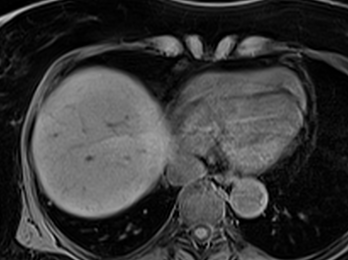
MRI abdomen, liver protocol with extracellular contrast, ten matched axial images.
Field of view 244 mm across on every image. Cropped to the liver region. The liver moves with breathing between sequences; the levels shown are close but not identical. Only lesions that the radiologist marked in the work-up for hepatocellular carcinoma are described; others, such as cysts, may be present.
(1/10) Fat-suppressed T1 before contrast.
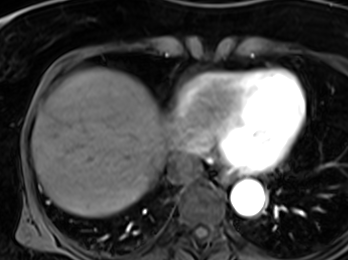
(2/10) Arterial phase, first of three in one breath-hold.
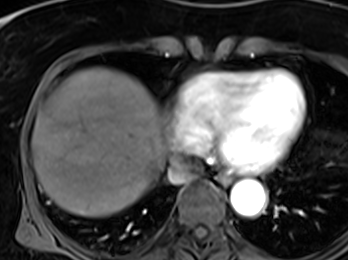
(3/10) Arterial phase, second of three in one breath-hold.
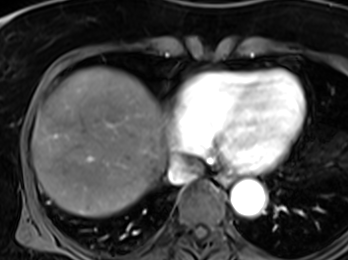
(4/10) Arterial phase, third of three in one breath-hold.
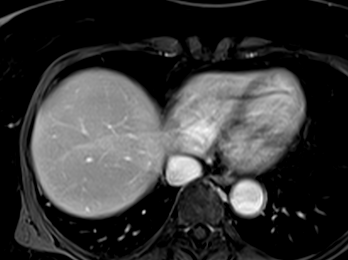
(5/10) Portal venous phase T1 with fat suppression.
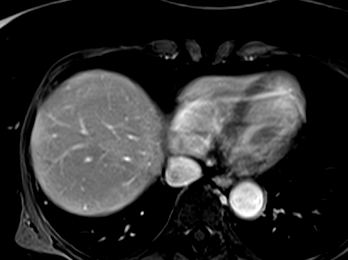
(6/10) Delayed phase T1 with fat suppression.
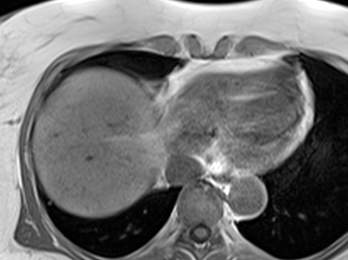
(7/10) T1 in-phase.
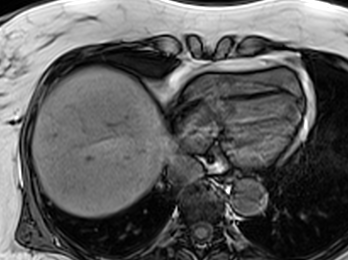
(8/10) T1 out-of-phase.
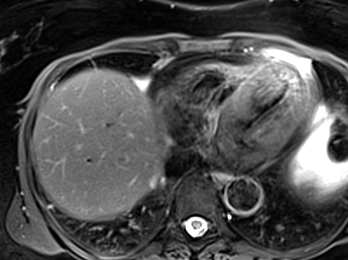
(9/10) T2 with fat suppression.
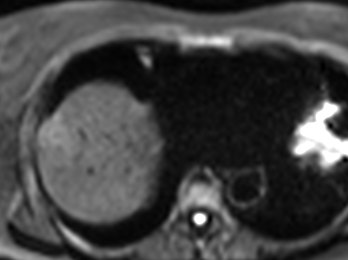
(10/10) Diffusion-weighted, high b-value (b = 800).
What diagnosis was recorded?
No HCC was found on this exam. No cirrhosis was recorded.